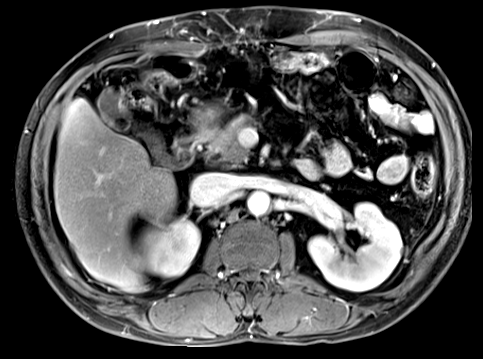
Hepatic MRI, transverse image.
T1 fat-sat after contrast, portal venous phase.
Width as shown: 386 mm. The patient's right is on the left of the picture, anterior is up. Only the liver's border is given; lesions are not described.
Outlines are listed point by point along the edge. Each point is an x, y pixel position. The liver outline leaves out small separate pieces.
The outline of the liver runs through (79, 100) (85, 101) (90, 105) (101, 123) (113, 135) (128, 140) (140, 147) (146, 155) (149, 168) (153, 170) (163, 170) (168, 174) (174, 184) (174, 202) (169, 217) (156, 218) (151, 217) (142, 211) (136, 211) (129, 221) (127, 227) (127, 254) (130, 267) (134, 274) (140, 279) (140, 283) (135, 287) (118, 286) (93, 274) (85, 265) (75, 245) (70, 239) (59, 213) (56, 199) (56, 176) (58, 172) (60, 147) (68, 116) (71, 109).